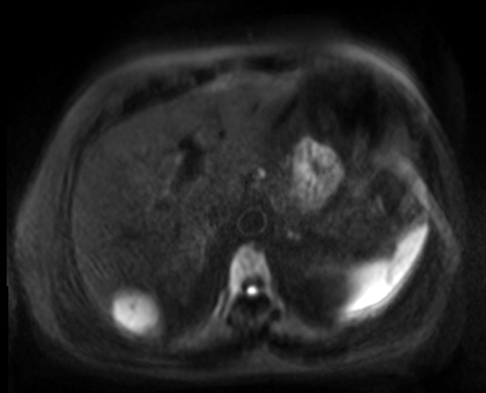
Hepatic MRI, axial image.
DWI at high b-value (b = 600).
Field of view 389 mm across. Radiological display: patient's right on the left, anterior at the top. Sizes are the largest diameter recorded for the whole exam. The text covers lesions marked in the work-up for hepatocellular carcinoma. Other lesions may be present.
A lesion of 5.0 cm in segments VI and VII is seen. It is much brighter than the liver on high b-value diffusion.